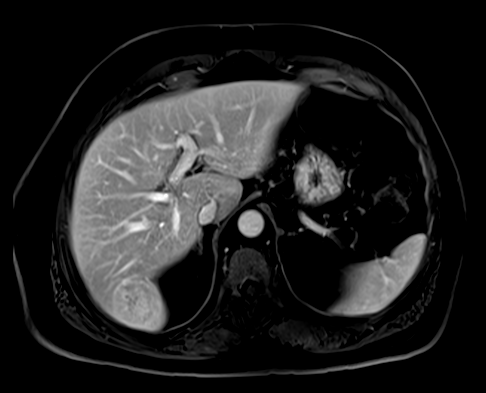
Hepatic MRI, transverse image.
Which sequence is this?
Delayed phase T1 with fat suppression.
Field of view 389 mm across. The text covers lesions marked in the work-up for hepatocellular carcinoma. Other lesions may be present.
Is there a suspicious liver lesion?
This image shows a lesion of 5.0 cm in segments VI and VII. It remains hyperintense to the liver in the delayed phase without washout. An enhancing capsule in the delayed phase was recorded for this lesion.
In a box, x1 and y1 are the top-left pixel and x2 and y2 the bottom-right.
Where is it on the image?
Bounding box of the lesion: x1=112 y1=282 x2=157 y2=327.